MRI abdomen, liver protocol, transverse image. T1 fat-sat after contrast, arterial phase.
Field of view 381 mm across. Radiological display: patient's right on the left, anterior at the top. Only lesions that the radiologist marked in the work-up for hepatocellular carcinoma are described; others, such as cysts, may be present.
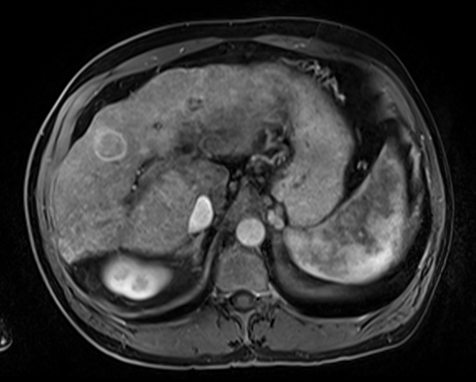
FINDINGS: 28 mm segment 8 lesion. It is brighter than the liver in the arterial phase.
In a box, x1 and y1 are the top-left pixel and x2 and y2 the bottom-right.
Position of the lesion: x1=95 y1=128 x2=125 y2=160. Box from a second reader's outline: x1=95 y1=128 x2=125 y2=158.
IMPRESSION: With all sequences, the radiologist's category is LI-RADS category LR-5 (definitely HCC). Diagnosed as hepatocellular carcinoma on imaging.